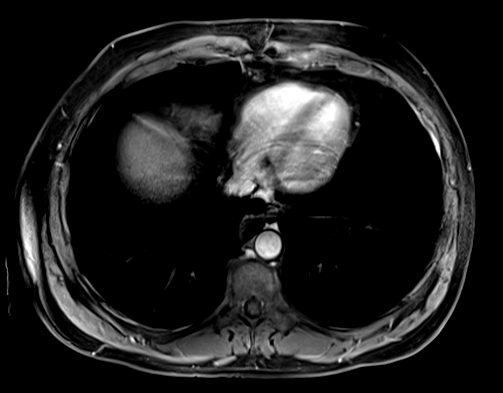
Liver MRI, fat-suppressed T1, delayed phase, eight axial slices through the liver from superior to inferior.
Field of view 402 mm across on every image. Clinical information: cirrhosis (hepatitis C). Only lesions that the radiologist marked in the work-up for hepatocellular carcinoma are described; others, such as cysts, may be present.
(1/8)
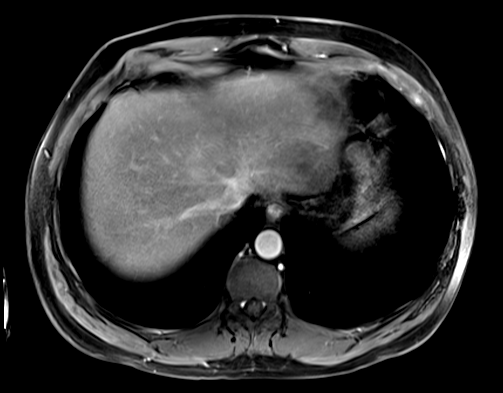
(2/8)
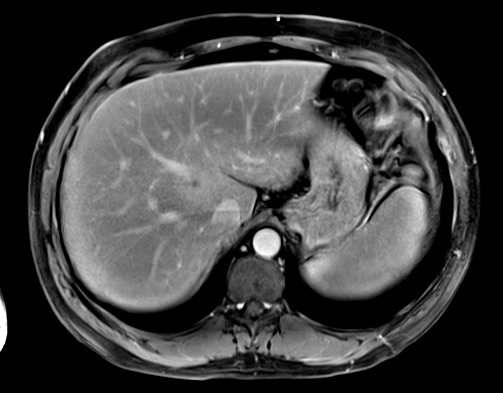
(3/8)
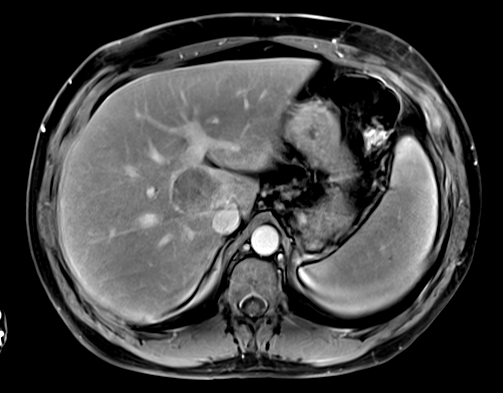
(4/8) A nodule of 1.9 cm in segment VII is about isointense to the liver in the delayed phase. A mass of 7.0 cm in segment I is darker than the liver in the delayed phase (washout) and has an enhancing capsule.
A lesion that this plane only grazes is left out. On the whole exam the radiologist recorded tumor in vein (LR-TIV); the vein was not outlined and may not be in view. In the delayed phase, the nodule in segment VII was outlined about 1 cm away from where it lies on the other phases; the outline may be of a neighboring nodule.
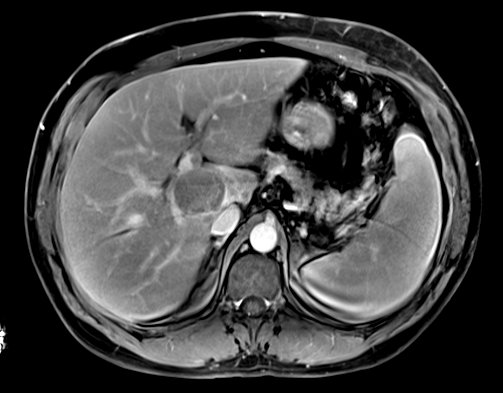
(5/8) The mass in segment I is seen again.
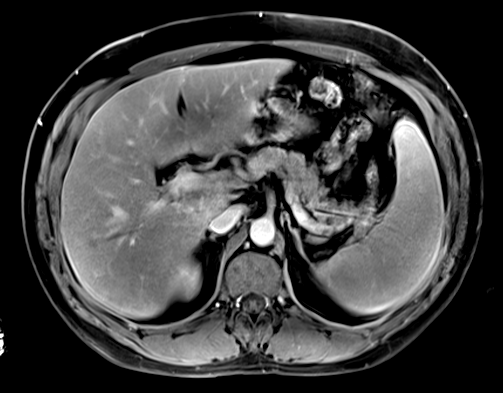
(6/8)
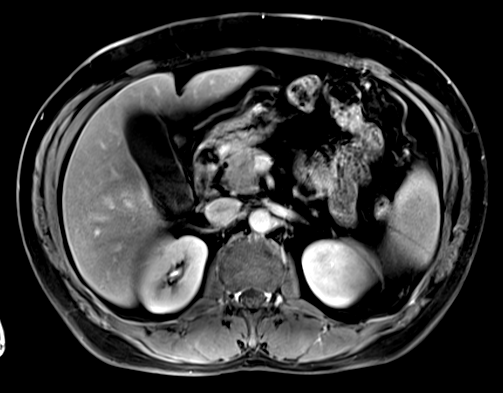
(7/8)
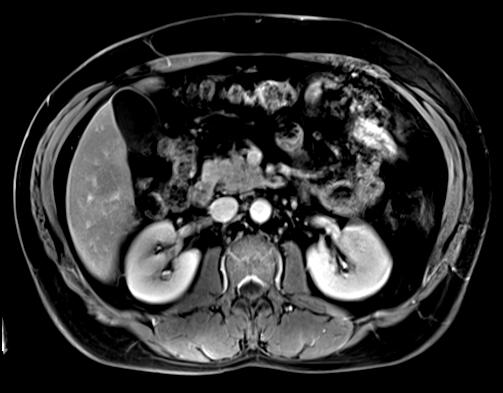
(8/8)
- Findings: The 2.2 cm nodule in segment VIII has no correlate in the delayed phase. The 2.4 cm segment V nodule has no correlate in the delayed phase.
- Impression: Marked on the whole exam (four): 7.0 cm segment I mass, recorded as HCC; nodule of 2.4 cm in segment V, LR-3, presumed dysplastic nodule; nodule of 2.2 cm in segment VIII, LR-3, biopsy-proven dysplastic nodule; 1.9 cm segment VII nodule, LR-5, biopsy-proven HCC. Recorded pattern: multiple tumors; Barcelona criteria: beyond early stage. The radiologist recorded mild cirrhotic distortion.